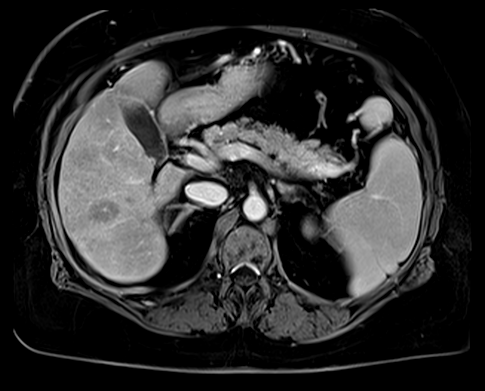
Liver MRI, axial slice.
Delayed phase T1 with fat suppression.
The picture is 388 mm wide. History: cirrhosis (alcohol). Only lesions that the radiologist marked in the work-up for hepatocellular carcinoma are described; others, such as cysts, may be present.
No HCC was found on this exam.